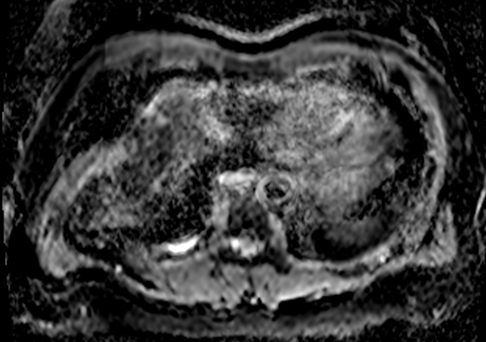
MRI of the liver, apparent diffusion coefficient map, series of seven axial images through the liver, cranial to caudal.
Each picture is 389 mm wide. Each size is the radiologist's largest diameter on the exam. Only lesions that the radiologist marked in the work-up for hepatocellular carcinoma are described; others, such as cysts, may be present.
1.
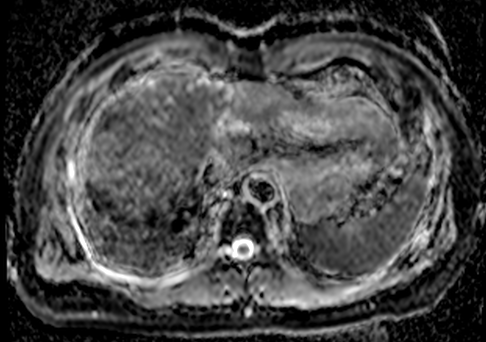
2.
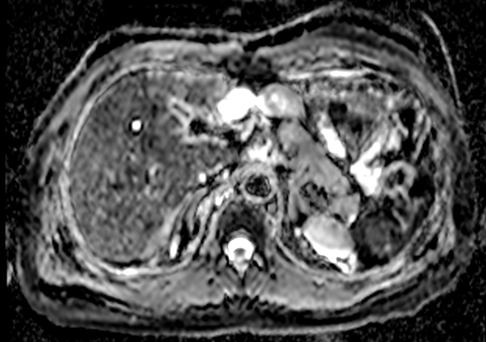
3.
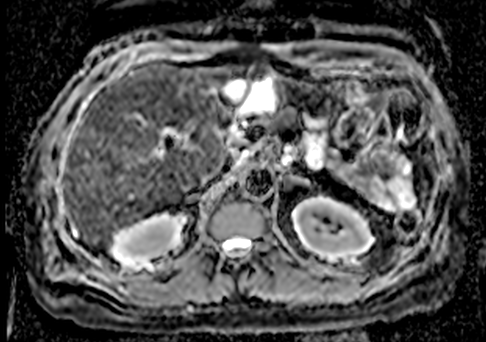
4.
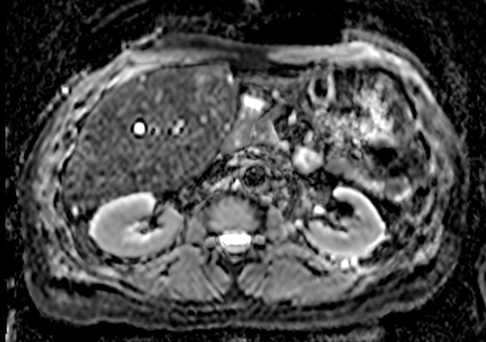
5.
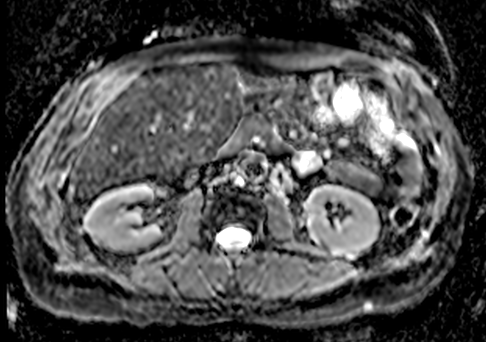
6.
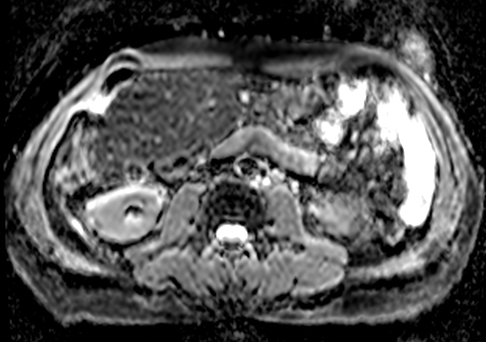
7.
No hepatocellular carcinoma was diagnosed in this patient. The liver is cirrhotic.